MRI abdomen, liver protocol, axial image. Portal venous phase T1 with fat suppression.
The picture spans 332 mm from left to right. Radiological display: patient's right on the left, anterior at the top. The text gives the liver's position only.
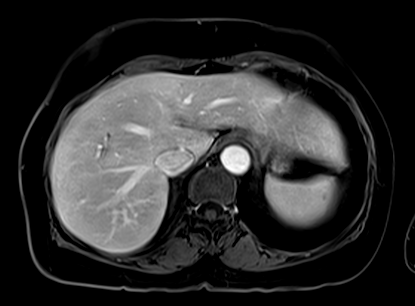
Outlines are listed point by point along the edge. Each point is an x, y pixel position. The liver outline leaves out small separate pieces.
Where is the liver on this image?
The outline of the liver runs through 206,71 230,72 232,74 254,78 264,84 291,93 314,106 325,118 339,140 340,151 336,155 336,158 328,162 319,162 298,151 278,146 273,147 260,138 249,135 245,132 224,128 217,138 212,141 208,150 200,160 189,169 174,176 172,181 172,199 168,215 144,246 125,252 100,251 84,243 78,238 77,233 69,226 56,209 52,200 52,189 50,187 52,146 65,124 75,111 98,91 123,78 131,78 145,74 171,74 174,72.